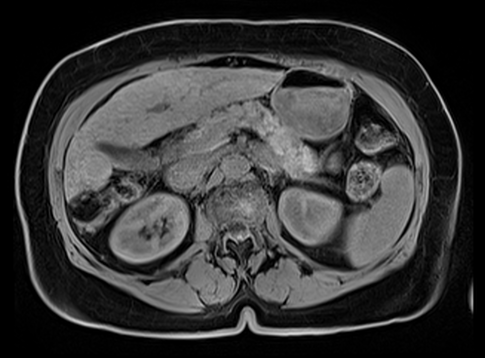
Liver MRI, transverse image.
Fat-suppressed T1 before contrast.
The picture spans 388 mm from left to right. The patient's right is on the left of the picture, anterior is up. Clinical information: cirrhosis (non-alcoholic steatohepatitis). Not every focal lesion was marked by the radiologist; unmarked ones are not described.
Description: An observation of 30 mm in segment V is seen. It is about isointense to the liver on pre-contrast T1.
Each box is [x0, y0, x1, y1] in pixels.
Position of the observation: [81, 152, 110, 189].